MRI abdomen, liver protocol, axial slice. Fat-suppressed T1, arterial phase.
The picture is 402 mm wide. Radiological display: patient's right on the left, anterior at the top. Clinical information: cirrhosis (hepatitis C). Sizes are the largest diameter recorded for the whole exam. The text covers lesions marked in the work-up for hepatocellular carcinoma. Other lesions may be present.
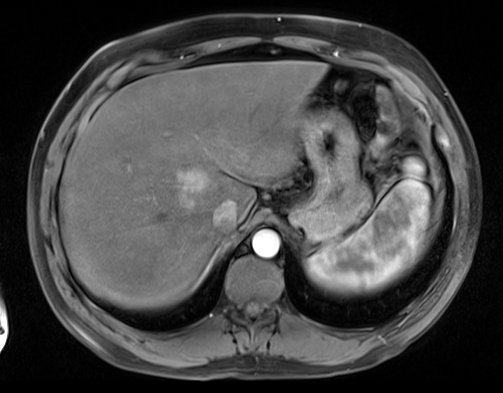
FINDINGS: 70 mm segment 1 observation. It shows arterial phase hyperenhancement. This slice passes off its center.
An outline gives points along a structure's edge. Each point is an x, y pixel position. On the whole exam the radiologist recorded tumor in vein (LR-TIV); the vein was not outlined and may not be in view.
The outline of the observation runs through (176, 167) (195, 167) (204, 172) (209, 179) (208, 186) (205, 190) (197, 193) (194, 196) (194, 207) (192, 210) (186, 210) (179, 207) (174, 180) (174, 170).